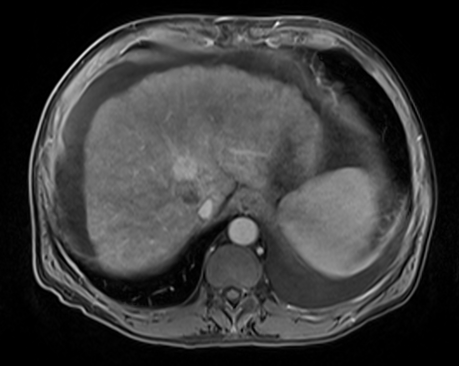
MRI of the liver, transverse image.
Arterial phase T1 with fat suppression.
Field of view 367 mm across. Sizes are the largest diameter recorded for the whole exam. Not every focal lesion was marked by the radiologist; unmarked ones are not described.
Reading: There is a lesion of 28 mm in segment 8. It is darker than the liver in the arterial phase. Arterial phase hyperenhancement was recorded for this lesion but is not obvious on this image. This image shows a 24 mm segment 8 lesion. It is brighter than the liver in the arterial phase.
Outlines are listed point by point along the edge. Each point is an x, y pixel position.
The outline of the 28 mm lesion in segment 8 runs through 194,179 196,179 199,183 201,189 201,199 197,203 184,202 177,196 174,187 181,180. Outline of the 24 mm lesion in segment 8: 181,158 193,160 195,172 190,177 183,177 178,179 175,177 174,167 178,160.